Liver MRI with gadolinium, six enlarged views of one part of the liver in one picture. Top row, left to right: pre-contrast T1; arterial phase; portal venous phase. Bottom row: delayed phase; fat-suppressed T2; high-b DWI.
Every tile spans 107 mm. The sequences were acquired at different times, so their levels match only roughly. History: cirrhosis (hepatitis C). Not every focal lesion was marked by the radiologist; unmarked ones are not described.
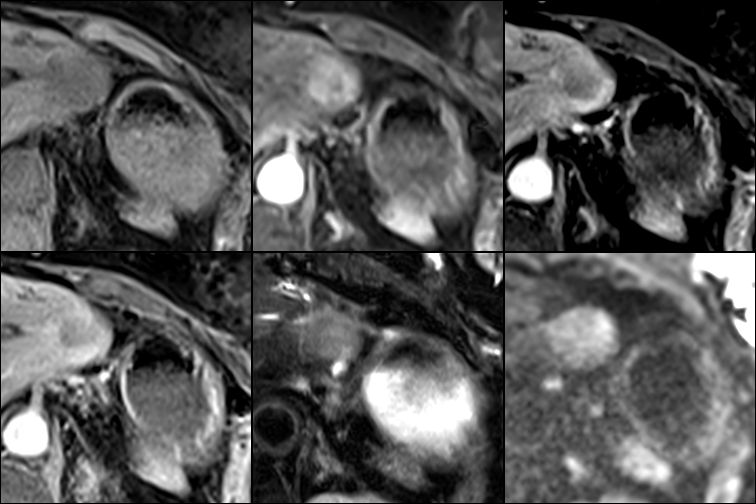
Description: This image shows a 32 mm observation in the liver. It has low signal on pre-contrast T1. It shows arterial phase hyperenhancement. It washes out in the portal venous phase and has an enhancing capsule. It is partly darker than the liver in the delayed phase (subtle washout). It is brighter than the liver on T2. It is brighter than the liver on high b-value diffusion.
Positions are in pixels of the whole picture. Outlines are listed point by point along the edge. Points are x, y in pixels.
On the portal venous phase tile, the outline of the observation runs through 578,56 597,56 612,74 612,93 605,103 595,108 574,102 557,85 554,78 557,65. On the pre-contrast T1 tile, the outline of the observation runs through 65,58 96,58 104,66 108,84 105,95 99,101 93,104 75,104 64,98 55,84 55,70 58,62.
Summary: 32 mm observation in the liver. Major LI-RADS features recorded: arterial phase hyperenhancement, washout and an enhancing capsule. Further features on the exam: fat in the lesion and necrosis. LR-5 (definitely HCC). Biopsy: moderately differentiated hepatocellular carcinoma.